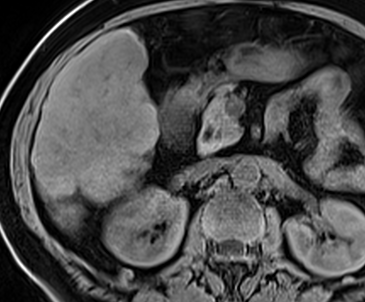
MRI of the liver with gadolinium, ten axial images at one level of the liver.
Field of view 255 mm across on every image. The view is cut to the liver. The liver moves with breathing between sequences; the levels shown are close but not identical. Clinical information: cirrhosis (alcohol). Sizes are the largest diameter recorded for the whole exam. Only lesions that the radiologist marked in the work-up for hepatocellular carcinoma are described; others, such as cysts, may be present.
(1/10) Unenhanced T1 fat-sat.
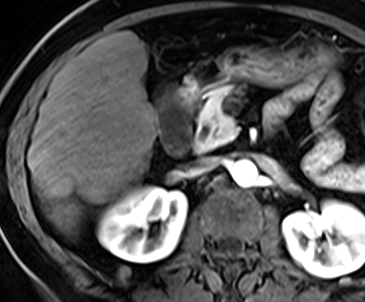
(2/10) First of three arterial acquisitions.
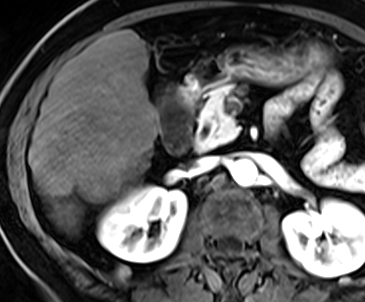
(3/10) Arterial phase, second of three in one breath-hold.
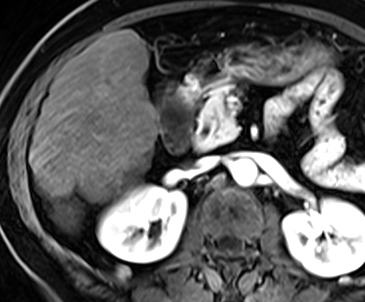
(4/10) Third of three arterial acquisitions.
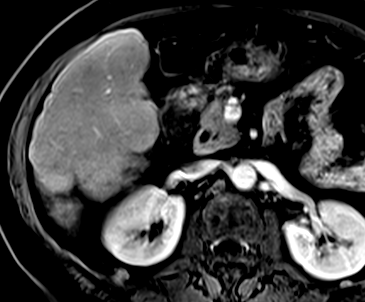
(5/10) Portal venous phase T1 with fat suppression.
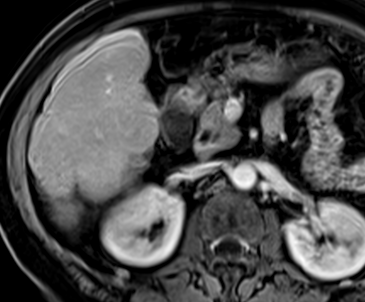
(6/10) Delayed phase T1 with fat suppression.
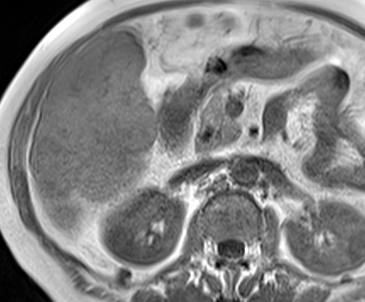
(7/10) In-phase T1.
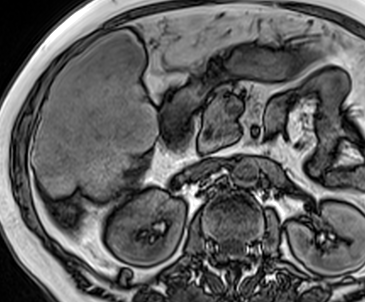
(8/10) Opposed-phase T1.
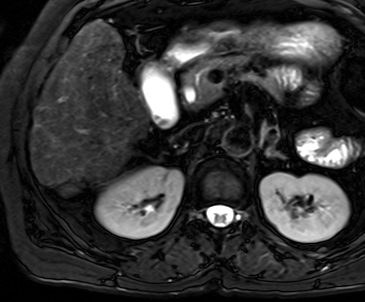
(9/10) T2 fat-sat.
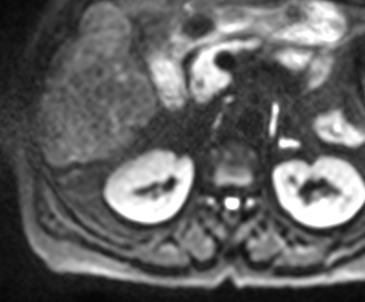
(10/10) DWI at high b-value, b800.
This patient had no HCC.